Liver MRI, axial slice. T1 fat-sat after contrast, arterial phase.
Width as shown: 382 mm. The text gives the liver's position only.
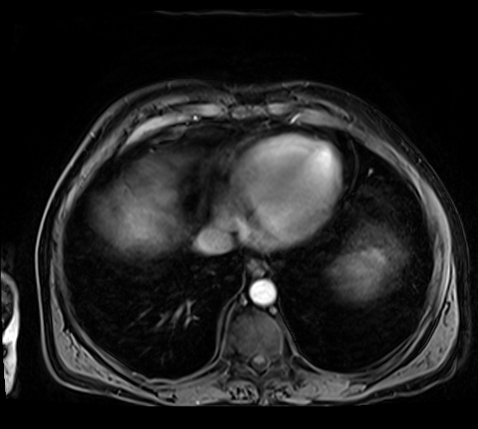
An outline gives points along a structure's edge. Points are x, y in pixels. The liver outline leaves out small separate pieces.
The outline of the liver runs through (164, 187) (166, 187) (172, 194) (172, 201) (168, 210) (170, 229) (164, 244) (159, 247) (149, 249) (133, 247) (127, 241) (126, 236) (126, 224) (132, 206) (138, 200) (147, 197).